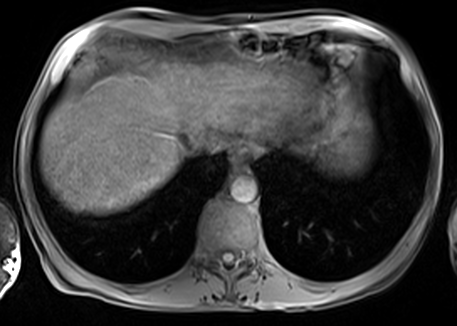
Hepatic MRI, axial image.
Unenhanced T1 fat-sat.
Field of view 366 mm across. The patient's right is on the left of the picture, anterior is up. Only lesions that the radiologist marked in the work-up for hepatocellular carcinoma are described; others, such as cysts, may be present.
Summary: No HCC was found on this exam. The liver is cirrhotic.